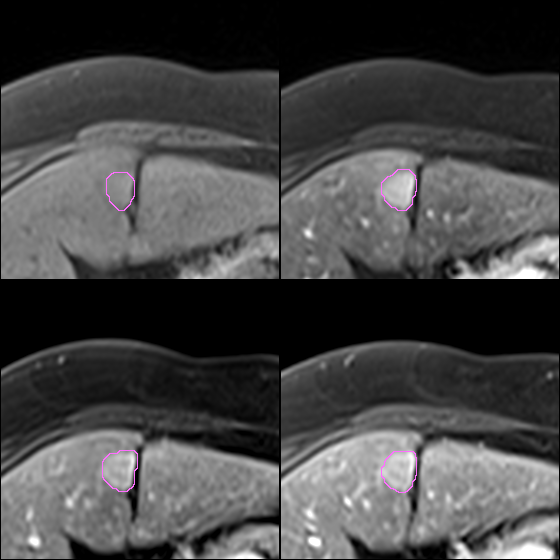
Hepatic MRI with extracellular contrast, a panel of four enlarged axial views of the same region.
Top row, left to right: pre-contrast T1; arterial phase. Bottom row: portal venous phase; delayed phase.
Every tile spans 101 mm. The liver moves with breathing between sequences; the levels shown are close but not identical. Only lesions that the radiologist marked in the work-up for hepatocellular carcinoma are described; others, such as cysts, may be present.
This image shows a 14 mm segment IV lesion. It is slightly brighter than the liver on pre-contrast T1. It shows arterial phase hyperenhancement. It is brighter than the liver in the portal venous phase and is bordered by an enhancing capsule. It is brighter than the liver in the delayed phase. Washout was recorded for this lesion but is not obvious on these views.
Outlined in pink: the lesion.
Major features: arterial phase hyperenhancement, washout and an enhancing capsule. LI-RADS LR-5. Biopsy showed well differentiated hepatocellular carcinoma.